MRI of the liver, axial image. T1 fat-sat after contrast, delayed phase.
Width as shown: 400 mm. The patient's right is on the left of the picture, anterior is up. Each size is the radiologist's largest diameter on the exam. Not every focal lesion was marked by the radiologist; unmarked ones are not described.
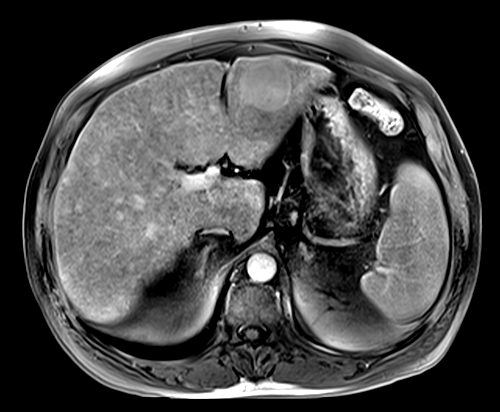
This image shows a 42 mm lesion in segment 3. It is brighter than the liver in the delayed phase. An enhancing capsule in the delayed phase was recorded for this lesion. Washout in the delayed phase was recorded for this lesion but is not obvious on this image.
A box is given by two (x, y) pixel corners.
The lesion lies within (245, 63)-(289, 107).